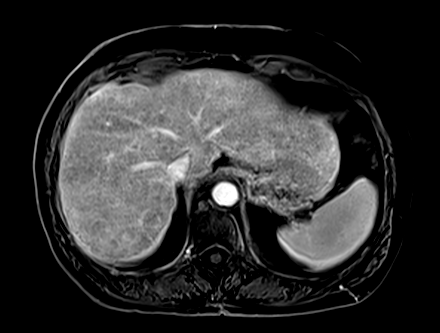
Hepatic MRI, transverse image.
Fat-suppressed T1, delayed phase.
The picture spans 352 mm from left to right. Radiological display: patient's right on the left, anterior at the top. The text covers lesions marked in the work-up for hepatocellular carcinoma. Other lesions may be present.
This image shows a 30 mm mass in segment VII. It shows subtle washout in the delayed phase. This slice passes off its center. The radiologist also recorded an enhancing capsule in the delayed phase. On the whole exam it was read as LR-5, definitely HCC. Diagnosed as hepatocellular carcinoma on imaging.